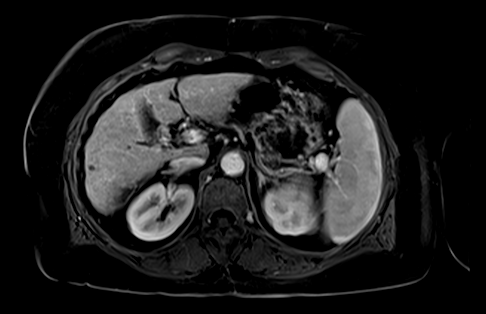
Liver MRI, axial image.
Fat-suppressed T1, portal venous phase.
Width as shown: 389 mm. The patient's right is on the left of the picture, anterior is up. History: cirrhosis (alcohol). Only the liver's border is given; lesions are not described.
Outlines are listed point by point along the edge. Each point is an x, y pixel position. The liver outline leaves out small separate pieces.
Liver outline: (170, 80) (175, 80) (175, 82) (172, 86) (172, 91) (168, 93) (166, 99) (168, 101) (176, 102) (180, 106) (181, 117) (175, 122) (169, 123) (157, 120) (145, 96) (139, 93) (135, 98) (135, 105) (140, 118) (143, 140) (133, 142) (135, 144) (156, 148) (158, 150) (196, 148) (206, 145) (208, 156) (173, 156) (153, 168) (146, 175) (138, 178) (132, 183) (129, 183) (116, 197) (109, 212) (103, 212) (97, 209) (93, 205) (86, 190) (87, 147) (95, 134) (102, 117) (119, 99) (123, 98) (130, 92) (143, 87) (166, 83). Another part of it: (215, 74) (242, 74) (252, 76) (251, 80) (235, 90) (233, 98) (227, 103) (226, 112) (221, 117) (207, 117) (202, 114) (189, 114) (182, 104) (179, 85) (190, 75).